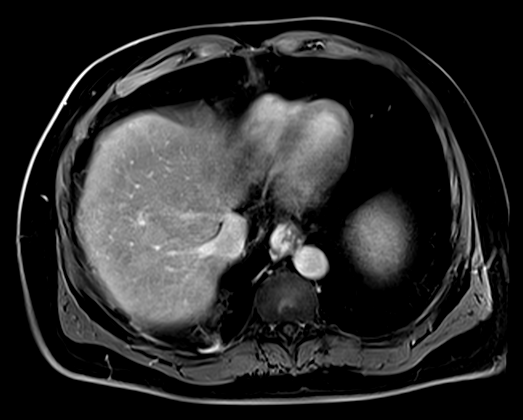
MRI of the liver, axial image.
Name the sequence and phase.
Fat-suppressed T1, portal venous phase.
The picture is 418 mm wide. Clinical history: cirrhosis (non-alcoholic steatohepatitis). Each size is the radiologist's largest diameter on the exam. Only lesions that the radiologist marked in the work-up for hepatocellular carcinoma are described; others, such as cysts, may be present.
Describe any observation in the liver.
Lesion of 26 mm in segment 8. It shows no washout in the portal venous phase and shows no capsule.
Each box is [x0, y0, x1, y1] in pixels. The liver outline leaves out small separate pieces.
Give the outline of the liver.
Bounding box of the liver: [81, 116, 246, 320].